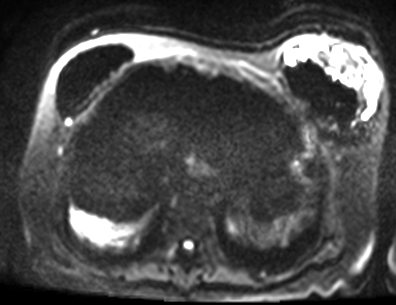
Liver MRI, DWI at high b-value (b = 800), seven axial slices through the liver from superior to inferior.
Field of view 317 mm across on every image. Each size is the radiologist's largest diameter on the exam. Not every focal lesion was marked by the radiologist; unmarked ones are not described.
1.
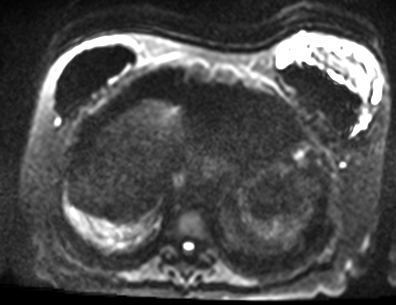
2.
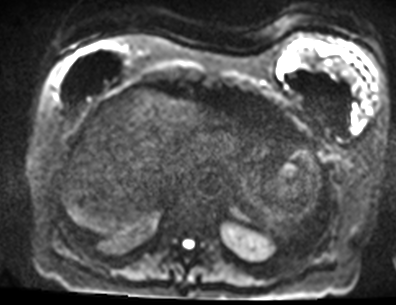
3.
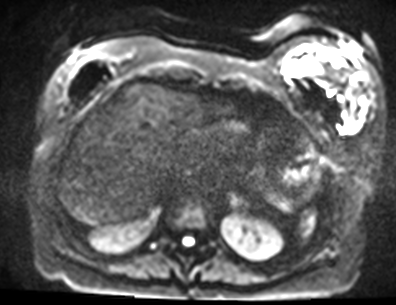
4.
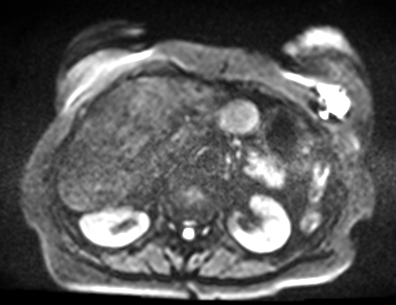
5. A lesion of 32 mm in the liver is brighter than the liver on high b-value diffusion.
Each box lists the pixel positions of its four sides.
The lesion lies within left=221, top=99, right=258, bottom=133.
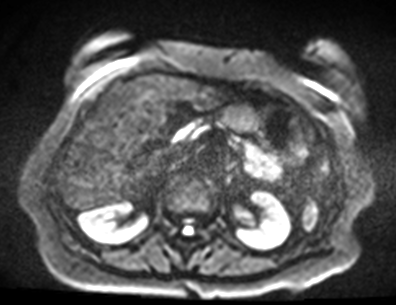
6. The lesion is seen again. The lesion lies within left=223, top=103, right=256, bottom=131.
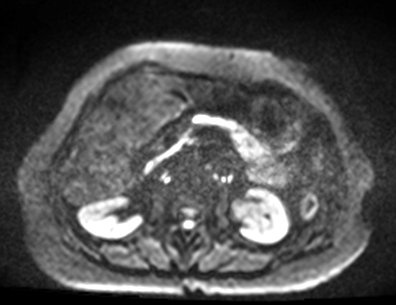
7.
Summary: One lesion marked on this exam: lesion of 32 mm in the liver, LR-5, biopsy-proven HCC. Recorded pattern: single tumor; Barcelona criteria: early stage. The liver is cirrhotic. The radiologist recorded mild cirrhotic distortion.